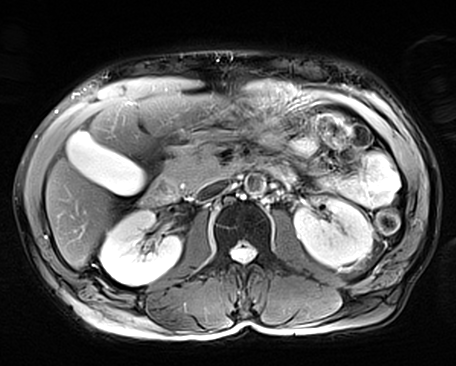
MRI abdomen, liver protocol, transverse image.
T2 with fat suppression.
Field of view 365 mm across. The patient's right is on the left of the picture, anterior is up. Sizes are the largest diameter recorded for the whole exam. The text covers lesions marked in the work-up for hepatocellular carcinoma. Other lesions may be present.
Impression: No hepatocellular carcinoma was diagnosed in this patient. Chronic liver disease without cirrhosis.
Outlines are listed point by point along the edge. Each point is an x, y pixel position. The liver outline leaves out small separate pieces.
The liver's border passes through (166, 95) (213, 95) (221, 96) (227, 101) (216, 111) (203, 115) (189, 123) (184, 123) (179, 127) (155, 138) (142, 152) (121, 152) (98, 143) (91, 135) (93, 122) (105, 110) (115, 106) (135, 106) (144, 100). A separate part of the liver in this plane: (61, 162) (64, 162) (74, 170) (78, 176) (101, 191) (110, 206) (110, 214) (101, 235) (96, 240) (84, 261) (76, 265) (65, 256) (56, 237) (56, 231) (49, 211) (49, 193) (47, 190) (49, 187) (50, 177) (56, 165).